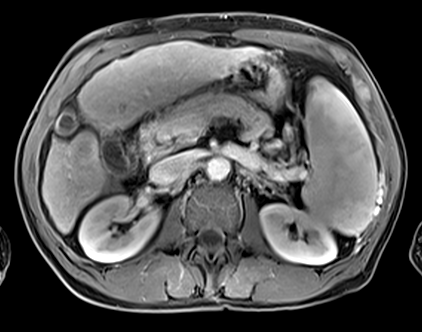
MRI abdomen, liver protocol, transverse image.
T1 fat-sat after contrast, portal venous phase.
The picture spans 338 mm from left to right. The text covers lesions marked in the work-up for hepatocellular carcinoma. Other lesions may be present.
Findings: A 29 mm segment V nodule is seen. It is darker than the liver in the portal venous phase (washout). An enhancing capsule in the portal venous phase was recorded for this lesion.
Impression: On the whole exam it was read as LR-5, definitely HCC. Biopsy showed well differentiated hepatocellular carcinoma.